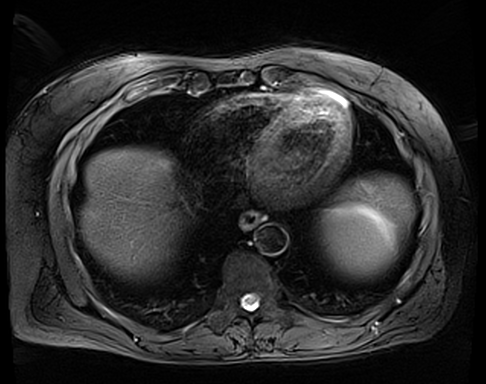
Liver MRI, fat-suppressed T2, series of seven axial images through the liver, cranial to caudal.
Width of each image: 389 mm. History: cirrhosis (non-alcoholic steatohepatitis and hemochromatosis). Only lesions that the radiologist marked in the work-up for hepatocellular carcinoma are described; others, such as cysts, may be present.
(1/7)
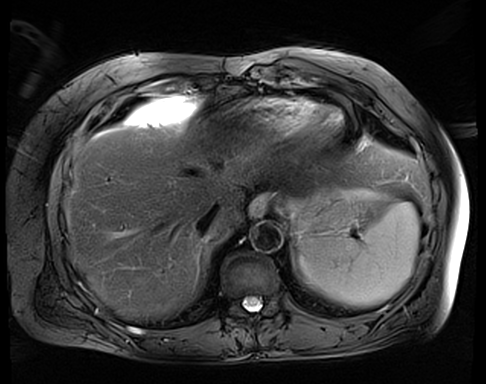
(2/7)
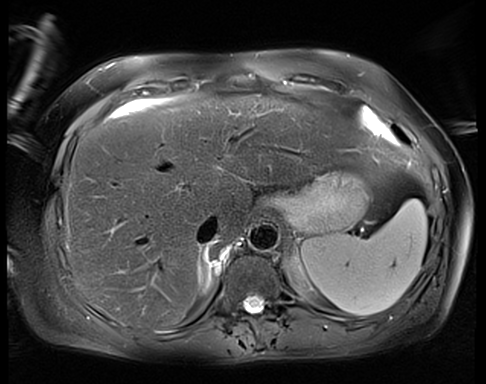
(3/7)
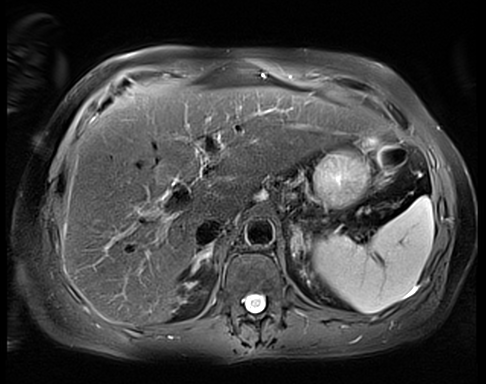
(4/7)
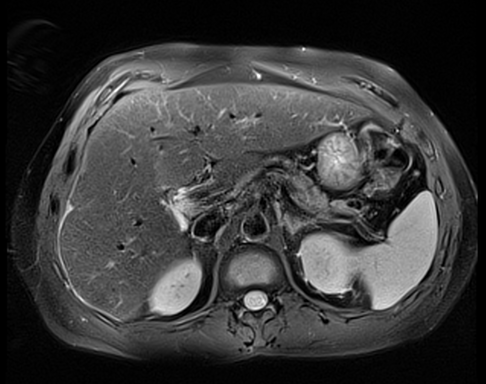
(5/7)
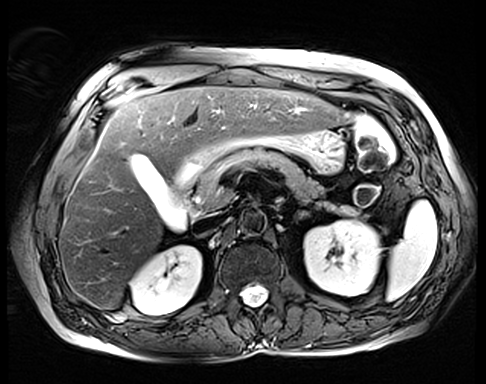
(6/7)
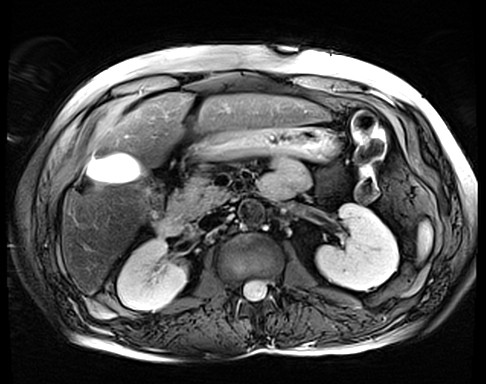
(7/7)
No HCC was found on this exam.